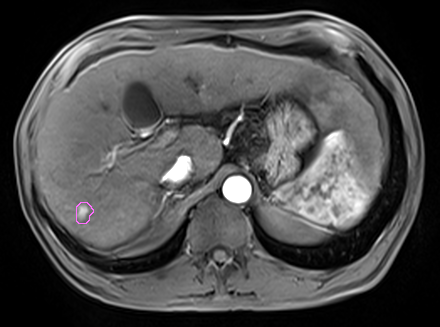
Hepatic MRI, axial slice.
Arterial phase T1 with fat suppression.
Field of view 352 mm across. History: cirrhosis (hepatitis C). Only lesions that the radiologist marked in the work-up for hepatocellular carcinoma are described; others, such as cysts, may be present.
There is a lesion of 1.5 cm in segment VII. It is hyperenhancing in the arterial phase.
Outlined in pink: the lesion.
On the whole exam it was read as LI-RADS LR-5. Diagnosed as hepatocellular carcinoma on imaging.